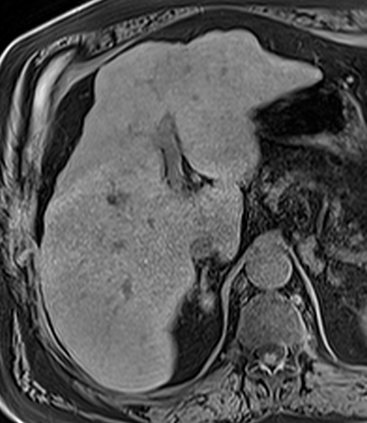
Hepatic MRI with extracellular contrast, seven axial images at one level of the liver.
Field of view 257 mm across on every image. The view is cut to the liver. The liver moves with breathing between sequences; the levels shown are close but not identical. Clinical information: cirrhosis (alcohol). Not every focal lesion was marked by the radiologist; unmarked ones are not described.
Image 1 of 7: Unenhanced T1 fat-sat.
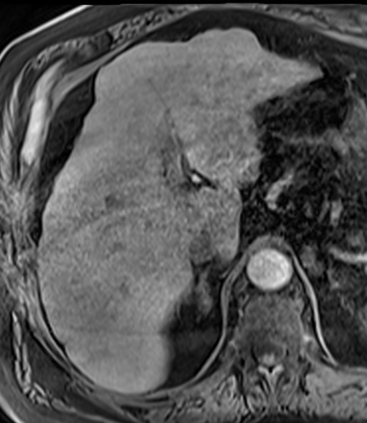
Image 2 of 7: Arterial phase T1 with fat suppression.
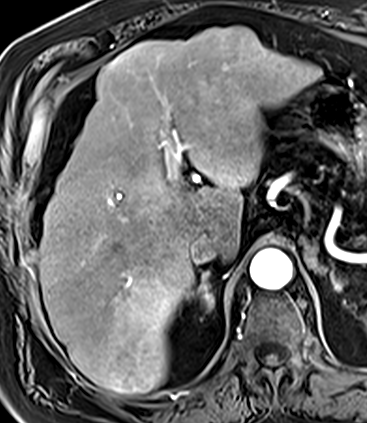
Image 3 of 7: Portal venous phase T1 with fat suppression.
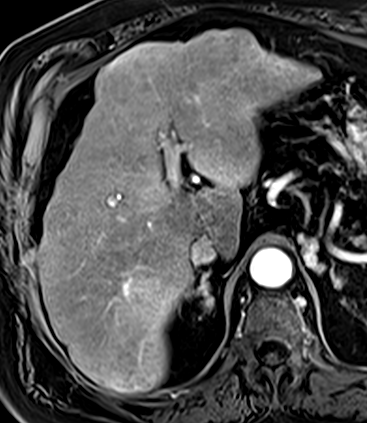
Image 4 of 7: Fat-suppressed T1, delayed phase.
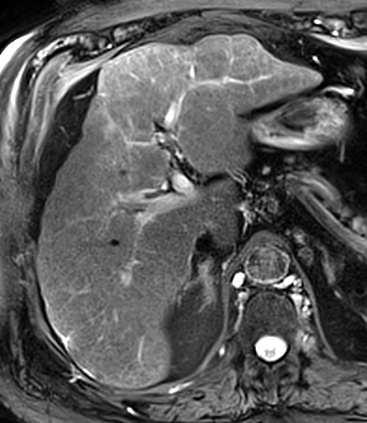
Image 5 of 7: T2 with fat suppression.
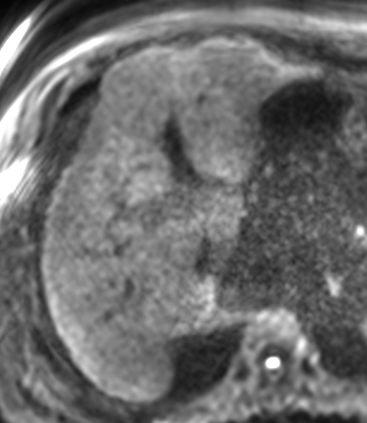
Image 6 of 7: DWI at high b-value, b800.
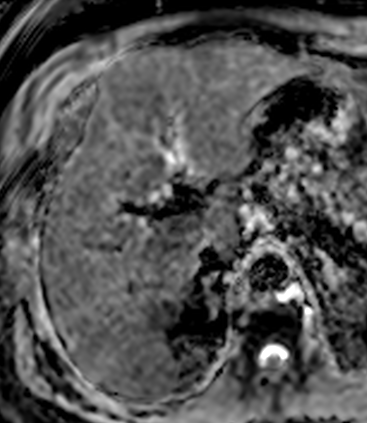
Image 7 of 7: Apparent diffusion coefficient map.
No hepatocellular carcinoma was diagnosed in this patient.